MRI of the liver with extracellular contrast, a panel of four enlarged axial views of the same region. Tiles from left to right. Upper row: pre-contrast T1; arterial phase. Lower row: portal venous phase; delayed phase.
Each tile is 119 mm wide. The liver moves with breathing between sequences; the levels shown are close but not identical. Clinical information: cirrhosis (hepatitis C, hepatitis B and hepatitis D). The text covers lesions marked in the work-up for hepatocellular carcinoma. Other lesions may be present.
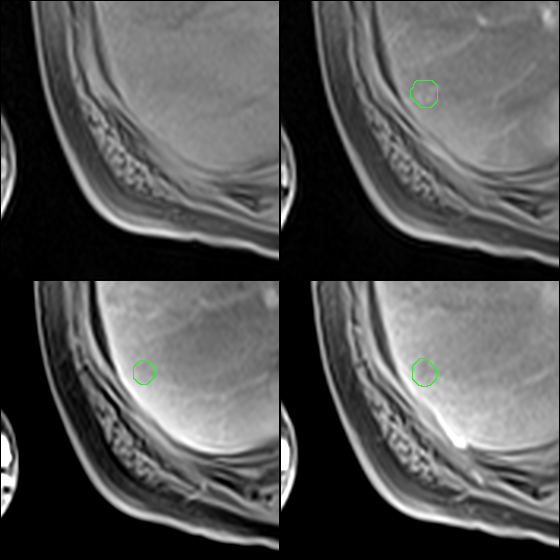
FINDINGS: There is a 13 mm lesion in segment 7. It is brighter than the liver in the arterial phase. It is about isointense to the liver in the portal venous phase and is bordered by an enhancing capsule. It washes out in the delayed phase. It has no correlate on pre-contrast T1.
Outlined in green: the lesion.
IMPRESSION: 13 mm segment 7 lesion. Major features: arterial phase hyperenhancement, washout and an enhancing capsule. LR-5 (definitely HCC). HCC by imaging criteria.